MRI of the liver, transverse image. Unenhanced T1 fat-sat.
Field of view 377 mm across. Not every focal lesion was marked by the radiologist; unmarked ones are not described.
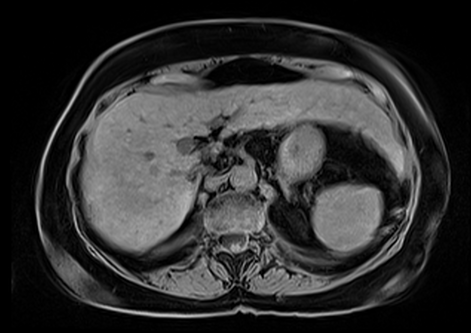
Reading: This image shows a 1.6 cm nodule in segment 8. It is darker than the liver on pre-contrast T1. This slice passes off its center.